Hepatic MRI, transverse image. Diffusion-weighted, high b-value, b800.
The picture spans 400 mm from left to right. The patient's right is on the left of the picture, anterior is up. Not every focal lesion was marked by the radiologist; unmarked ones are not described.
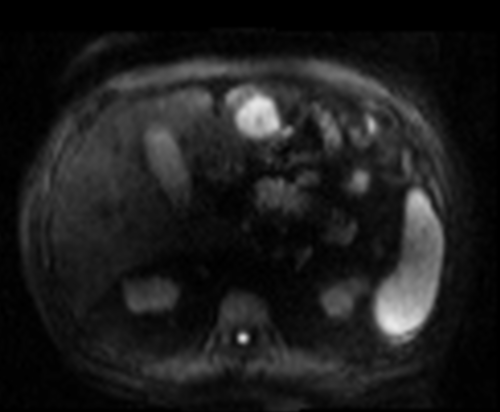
- Findings: There is a mass of 42 mm in segment 3. It is much brighter than the liver on high b-value diffusion.
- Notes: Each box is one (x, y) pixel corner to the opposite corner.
- Position: Position of the mass: (234, 97) to (278, 137).